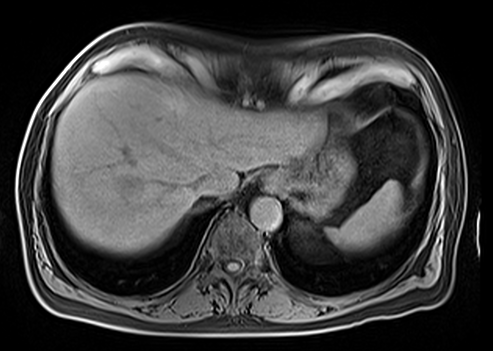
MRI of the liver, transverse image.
Pre-contrast T1 with fat suppression.
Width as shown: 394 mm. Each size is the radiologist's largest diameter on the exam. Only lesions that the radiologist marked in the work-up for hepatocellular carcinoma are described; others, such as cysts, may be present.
FINDINGS: This image shows a lesion of 30 mm in segment VII. It is darker than the liver on pre-contrast T1.
Conclusion: Reading of the full exam: LI-RADS LR-5. Tissue diagnosis: poorly differentiated HCC.